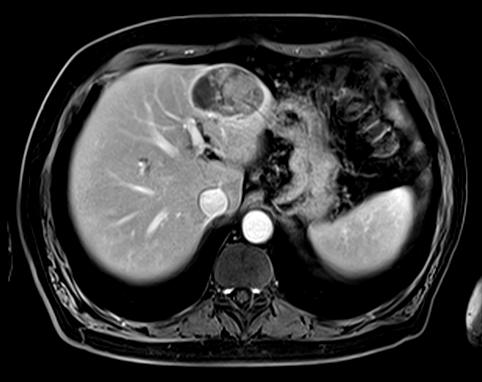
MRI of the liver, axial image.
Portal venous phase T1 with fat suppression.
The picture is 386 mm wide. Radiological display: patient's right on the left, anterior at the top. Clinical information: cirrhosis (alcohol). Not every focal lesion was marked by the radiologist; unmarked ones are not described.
{"findings": "This image shows a 62 mm lesion in segments 2 and 3. It is darker than the liver in the portal venous phase (washout). An enhancing capsule in the portal venous phase was recorded for this lesion.",
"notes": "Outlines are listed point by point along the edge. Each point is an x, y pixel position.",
"position": "Outline of the lesion: (217, 64) (236, 64) (260, 77) (267, 91) (267, 105) (248, 118) (232, 121) (218, 113) (202, 110) (197, 104) (194, 88) (199, 77) (207, 69).", "impression": "On the whole exam it was read as LI-RADS category LR-5 (definitely HCC). Diagnosed as hepatocellular carcinoma on imaging."}